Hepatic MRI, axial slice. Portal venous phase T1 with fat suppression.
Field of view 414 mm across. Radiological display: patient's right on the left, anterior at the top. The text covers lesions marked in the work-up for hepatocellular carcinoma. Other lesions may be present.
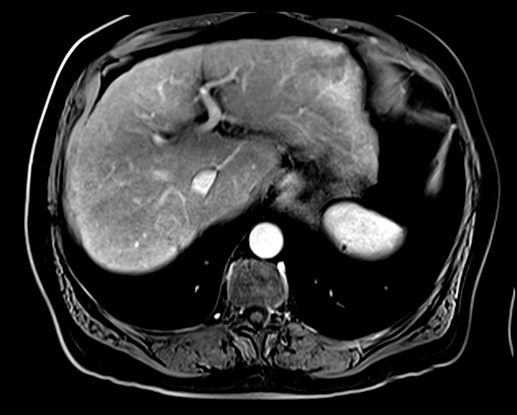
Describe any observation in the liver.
A 28 mm segment 7 observation is seen. It is about isointense to the liver in the portal venous phase and shows no capsule. It is cut away from its widest part here. Washout in the portal venous phase was recorded for this lesion and is subtle at most on this image.
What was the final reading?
On the whole exam it was read as LR-5, definitely HCC. Tissue diagnosis: well differentiated HCC.